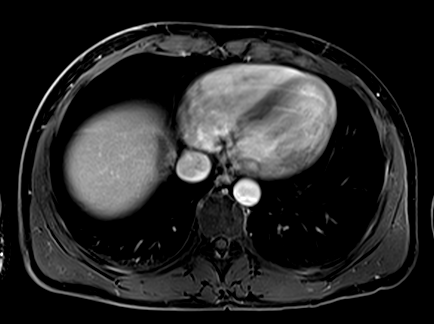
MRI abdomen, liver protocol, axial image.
T1 fat-sat after contrast, portal venous phase.
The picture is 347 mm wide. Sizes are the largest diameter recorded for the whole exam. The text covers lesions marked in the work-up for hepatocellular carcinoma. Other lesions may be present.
Conclusion: No hepatocellular carcinoma was diagnosed in this patient. No cirrhosis was recorded.
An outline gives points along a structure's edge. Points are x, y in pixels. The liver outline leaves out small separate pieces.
The liver's border passes through 129,106 139,106 141,108 151,109 160,115 160,130 169,146 168,164 160,177 154,183 153,187 140,200 114,214 101,214 86,208 72,191 68,178 69,153 71,151 72,144 89,124 110,112 118,111.